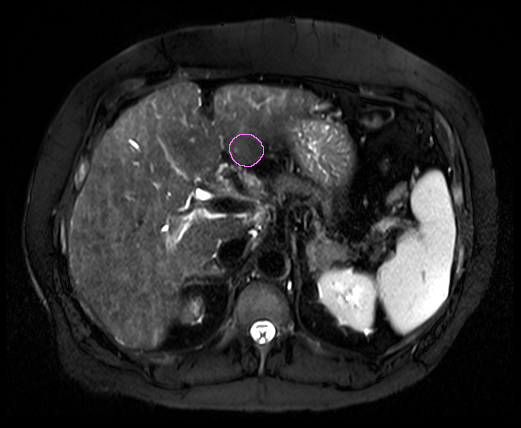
Hepatic MRI, axial slice.
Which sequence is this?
T2 fat-sat.
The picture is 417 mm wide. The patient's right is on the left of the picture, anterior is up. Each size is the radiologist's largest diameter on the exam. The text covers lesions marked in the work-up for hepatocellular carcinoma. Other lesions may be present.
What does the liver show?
This image shows a nodule of 2.5 cm in segment III. It is about isointense to the liver on T2.
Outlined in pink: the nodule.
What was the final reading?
On the whole exam it was read as LR-5 (definitely HCC). Diagnosed as hepatocellular carcinoma on imaging.